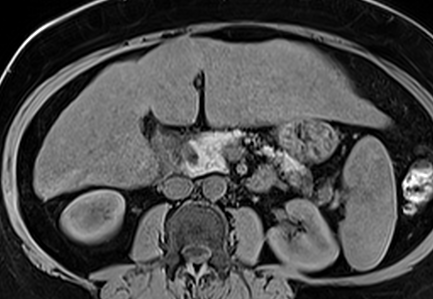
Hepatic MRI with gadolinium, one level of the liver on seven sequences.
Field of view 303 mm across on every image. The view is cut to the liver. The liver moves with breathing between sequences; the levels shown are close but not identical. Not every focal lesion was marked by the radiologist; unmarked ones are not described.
1. Fat-suppressed T1 before contrast.
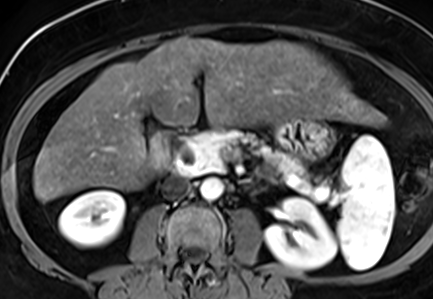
2. T1 fat-sat after contrast, arterial phase.
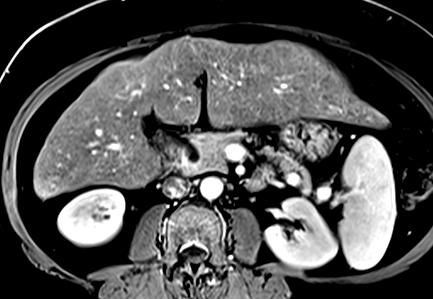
3. Portal venous phase T1 with fat suppression.
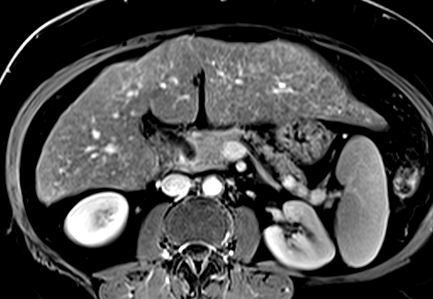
4. Delayed phase T1 with fat suppression.
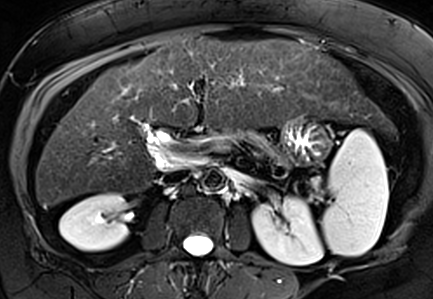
5. Fat-suppressed T2.
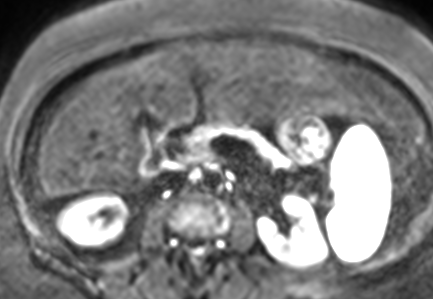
6. DWI at high b-value (b = 800 s/mm²).
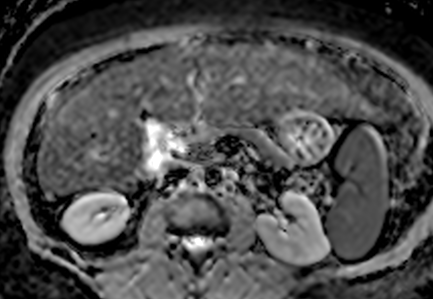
7. Apparent diffusion coefficient map.
IMPRESSION: No hepatocellular carcinoma was diagnosed in this patient. Known cirrhosis.